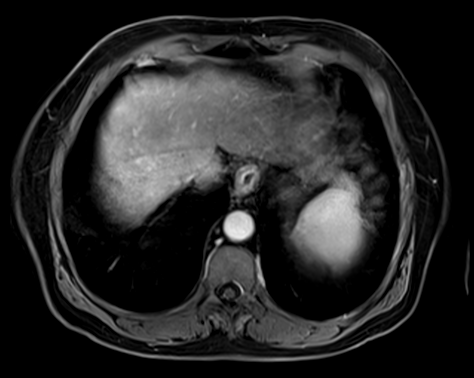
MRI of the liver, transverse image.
Portal venous phase T1 with fat suppression.
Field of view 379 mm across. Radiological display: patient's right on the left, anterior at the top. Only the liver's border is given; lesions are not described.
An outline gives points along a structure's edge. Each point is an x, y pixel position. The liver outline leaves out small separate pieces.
The outline of the liver runs through 199,80 234,81 245,86 254,86 260,89 270,90 279,95 284,95 293,99 315,120 340,169 344,182 335,178 326,177 312,169 300,165 290,164 275,158 257,155 243,150 234,150 227,144 218,140 212,146 218,159 218,172 211,184 205,186 199,183 204,171 204,162 197,162 183,175 171,190 165,193 142,214 139,214 134,218 126,218 118,214 111,204 105,183 106,130 118,104 131,90 140,84 178,84.